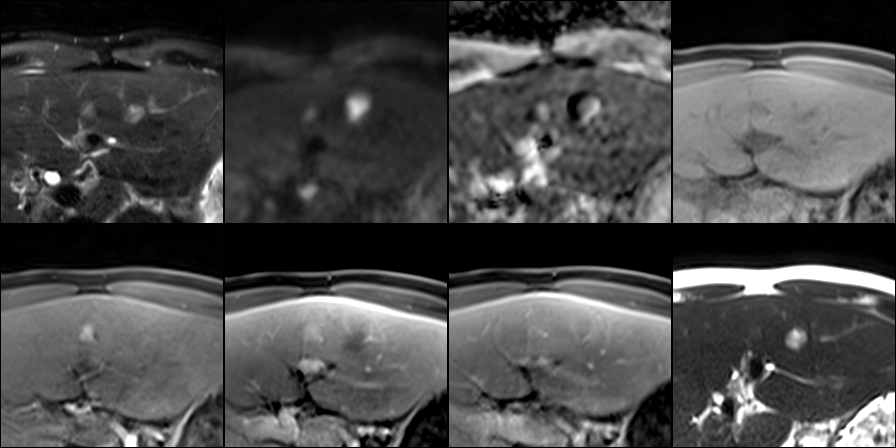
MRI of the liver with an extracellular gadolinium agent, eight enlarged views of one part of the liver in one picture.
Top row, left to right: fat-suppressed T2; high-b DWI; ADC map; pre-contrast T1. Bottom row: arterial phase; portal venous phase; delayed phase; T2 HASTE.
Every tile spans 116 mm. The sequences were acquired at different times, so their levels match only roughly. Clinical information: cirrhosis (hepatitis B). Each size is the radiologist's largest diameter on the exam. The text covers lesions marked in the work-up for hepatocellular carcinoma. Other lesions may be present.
There is a 12 mm lesion in segment 2. It is hyperintense on T2. It is hyperintense on high b-value diffusion. It is visible on the ADC map. It has low signal on pre-contrast T1. It shows arterial phase hyperenhancement. It is brighter than the liver in the portal venous phase and has no enhancing capsule. It is about isointense to the liver in the delayed phase. Washout was recorded for this lesion and is subtle at most on these views.
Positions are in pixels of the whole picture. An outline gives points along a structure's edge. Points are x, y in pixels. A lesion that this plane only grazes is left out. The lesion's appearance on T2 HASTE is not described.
Outline of the 12 mm lesion in segment 2 on the delayed phase tile: (532, 327) (537, 327) (541, 331) (540, 338) (536, 338) (530, 332). Major LI-RADS features recorded: arterial phase hyperenhancement and washout. LR-5 (definitely HCC). Diagnosed as hepatocellular carcinoma on imaging. Another marked finding is an 18 mm segment 2 lesion (LR-5, HCC by imaging).